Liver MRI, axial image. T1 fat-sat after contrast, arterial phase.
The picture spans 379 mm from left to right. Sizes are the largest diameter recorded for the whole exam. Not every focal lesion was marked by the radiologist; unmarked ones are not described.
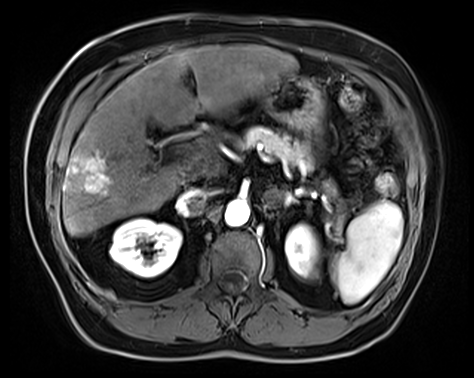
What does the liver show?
63 mm lesion in segments V, VI, VII and VIII. It shows arterial phase hyperenhancement.
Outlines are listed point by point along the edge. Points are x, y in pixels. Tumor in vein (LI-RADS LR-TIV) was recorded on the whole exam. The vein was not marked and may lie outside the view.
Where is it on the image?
The outline of the lesion runs through 84,134 92,150 98,151 107,160 107,177 111,182 111,190 106,198 100,198 97,193 68,190 63,187 72,153 81,135.